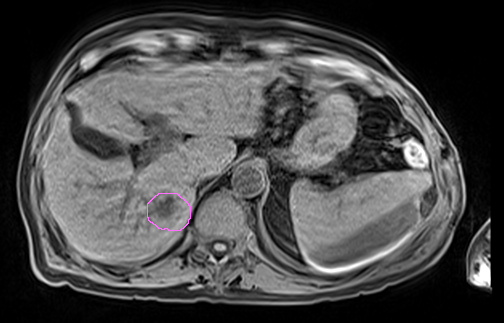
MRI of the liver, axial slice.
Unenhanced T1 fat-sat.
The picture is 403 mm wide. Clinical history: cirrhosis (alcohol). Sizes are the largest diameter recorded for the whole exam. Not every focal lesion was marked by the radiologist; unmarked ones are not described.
This image shows a 35 mm segment 7 lesion. It has low signal on pre-contrast T1.
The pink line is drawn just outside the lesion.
Reading of the full exam: LI-RADS LR-5. Tissue diagnosis: well differentiated HCC.